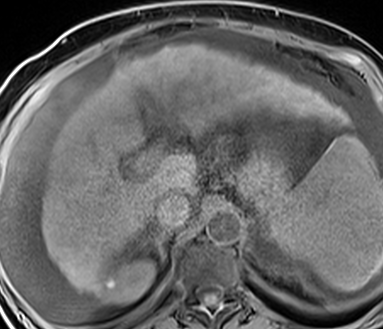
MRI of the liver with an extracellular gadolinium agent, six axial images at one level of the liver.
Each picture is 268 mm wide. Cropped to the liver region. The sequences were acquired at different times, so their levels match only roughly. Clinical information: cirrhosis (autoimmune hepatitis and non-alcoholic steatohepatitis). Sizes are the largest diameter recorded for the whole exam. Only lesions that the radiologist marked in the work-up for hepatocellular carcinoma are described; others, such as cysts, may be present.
(1/6) Unenhanced T1 fat-sat. The 18 mm segment III lesion is not visible on pre-contrast T1.
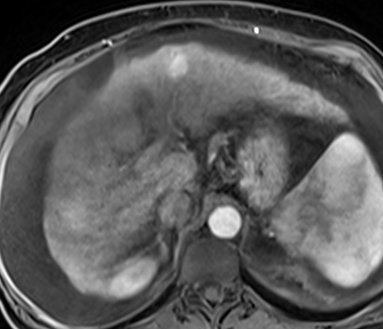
(2/6) Arterial phase T1 with fat suppression. The lesion in segment III enhances more than the liver in the arterial phase.
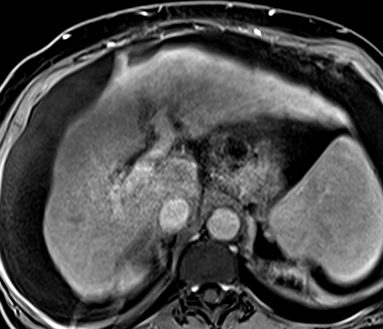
(3/6) Portal venous phase T1 with fat suppression. The lesion in segment III is about isointense to the liver in the portal venous phase and shows no capsule.
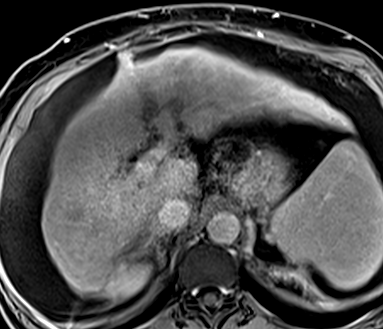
(4/6) Delayed phase T1 with fat suppression. The lesion in segment III is partly darker than the liver in the delayed phase (subtle washout).
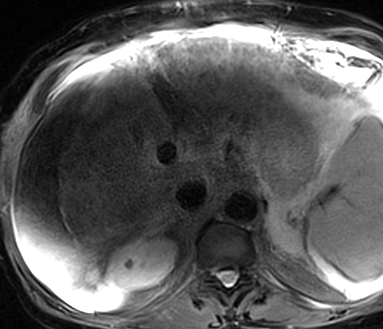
(5/6) T2 with fat suppression. The lesion in segment III cannot be told from the liver on T2.
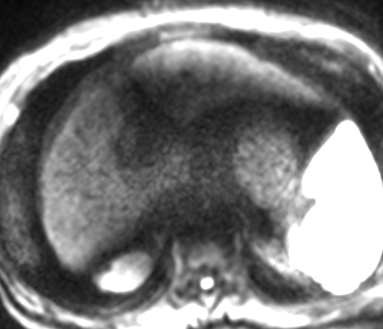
(6/6) Diffusion-weighted, high b-value (b = 800 s/mm²). The lesion in segment III is hyperintense on high b-value diffusion.
Conclusion: Lesion of 18 mm in segment III. Major LI-RADS features recorded: arterial phase hyperenhancement and washout. LR-5, definitely HCC. HCC by imaging criteria. A further 15 mm lesion in segment VI is also in view (LR-5, HCC by imaging).